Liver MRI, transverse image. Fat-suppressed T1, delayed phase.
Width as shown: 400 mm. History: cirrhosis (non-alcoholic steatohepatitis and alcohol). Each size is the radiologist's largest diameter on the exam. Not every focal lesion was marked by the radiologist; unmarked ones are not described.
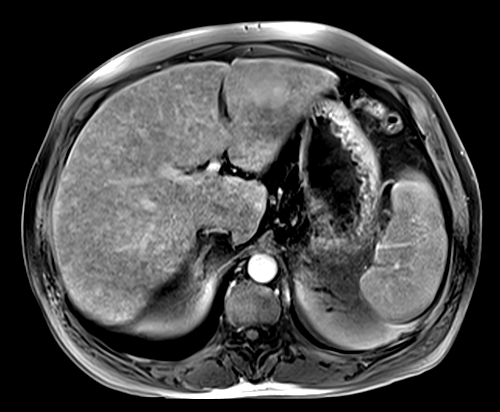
42 mm observation in segment 3. It has nearly the same signal as the liver in the delayed phase. This slice passes off its center. An enhancing capsule in the delayed phase was recorded for this lesion. Washout in the delayed phase was recorded for this lesion and is subtle at most on this image.
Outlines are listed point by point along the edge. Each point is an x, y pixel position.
Outline of the observation: 263,74 271,74 284,79 287,85 287,100 283,104 279,106 265,106 254,99 251,90 252,82 258,76. With all sequences, the radiologist's category is LR-5 (definitely HCC). HCC by imaging criteria.